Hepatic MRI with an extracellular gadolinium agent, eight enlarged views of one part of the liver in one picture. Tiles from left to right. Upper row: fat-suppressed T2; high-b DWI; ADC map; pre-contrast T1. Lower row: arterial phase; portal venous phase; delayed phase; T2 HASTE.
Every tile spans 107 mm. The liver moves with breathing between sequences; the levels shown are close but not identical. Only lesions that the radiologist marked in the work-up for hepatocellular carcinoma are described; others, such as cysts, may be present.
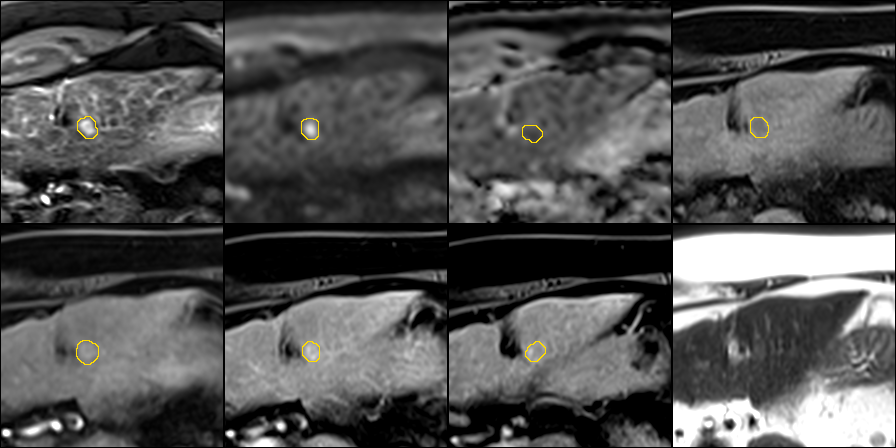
FINDINGS: There is a 10 mm segment III observation. It is hyperintense on T2. It is markedly hyperintense on high b-value diffusion. It can be seen on the ADC map. It is hypointense on pre-contrast T1. It is hyperenhancing in the arterial phase. It is brighter than the liver in the portal venous phase. It has nearly the same signal as the liver in the delayed phase and has an enhancing capsule. Washout was recorded for this lesion and is subtle at most on these views.
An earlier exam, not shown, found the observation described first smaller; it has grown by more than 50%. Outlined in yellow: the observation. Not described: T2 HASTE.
Impression: 10 mm segment III observation. LR-5 (definitely HCC). Diagnosed as hepatocellular carcinoma on imaging.